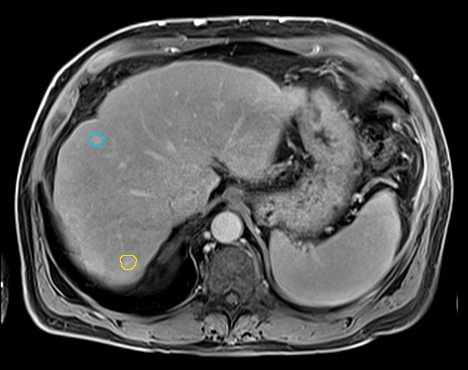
MRI abdomen, liver protocol, axial image.
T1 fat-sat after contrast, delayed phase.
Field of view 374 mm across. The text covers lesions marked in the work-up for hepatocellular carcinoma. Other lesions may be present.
Reading: This image shows a 12 mm segment VIII lesion. It shows no washout in the delayed phase and shows no capsule. There is a 15 mm lesion in segment VII. It remains hyperintense to the liver in the delayed phase without washout and shows no capsule. This slice passes off its center.
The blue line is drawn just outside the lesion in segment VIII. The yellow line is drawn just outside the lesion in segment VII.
Conclusion: Whole exam. The lesion in segment VIII: LR-2, hemangioma. The lesion in segment VII: LR-2, hemangioma.